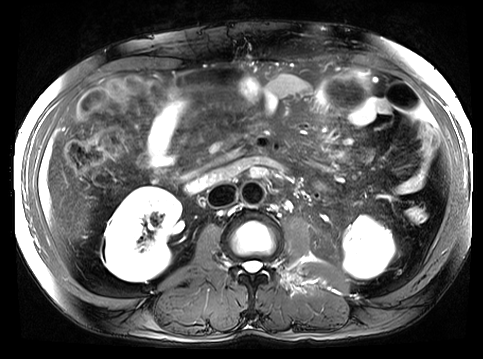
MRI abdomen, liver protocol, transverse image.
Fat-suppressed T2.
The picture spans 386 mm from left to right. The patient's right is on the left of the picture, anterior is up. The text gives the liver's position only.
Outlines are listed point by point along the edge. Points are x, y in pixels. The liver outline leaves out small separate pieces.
The outline of the liver runs through 58,139 60,140 60,154 62,160 78,191 85,200 83,227 77,234 75,234 66,225 58,209 51,182 53,158.